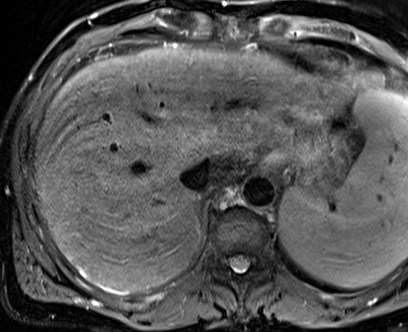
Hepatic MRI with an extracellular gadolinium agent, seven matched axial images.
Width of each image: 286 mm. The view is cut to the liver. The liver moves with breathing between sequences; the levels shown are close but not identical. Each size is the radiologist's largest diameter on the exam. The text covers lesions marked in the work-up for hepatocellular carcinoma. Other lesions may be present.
(1/7) Fat-suppressed T2. The 12 mm observation in segment 4 cannot be told from the liver on T2.
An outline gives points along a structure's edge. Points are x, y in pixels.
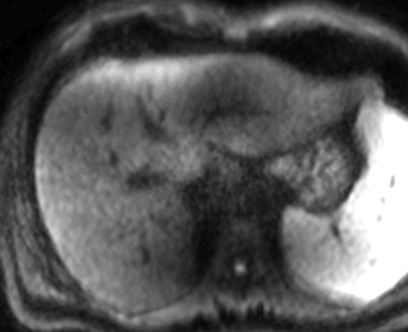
(2/7) Diffusion-weighted, high b-value, b600. The observation in segment 4 is not visible on high b-value diffusion.
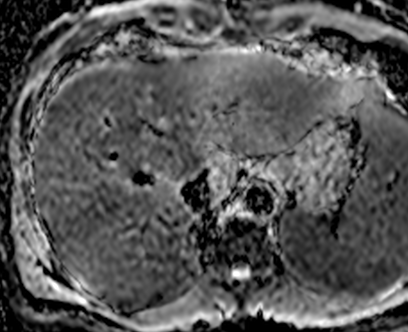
(3/7) Apparent diffusion coefficient map. The observation in segment 4 cannot be told from the liver on the ADC map.
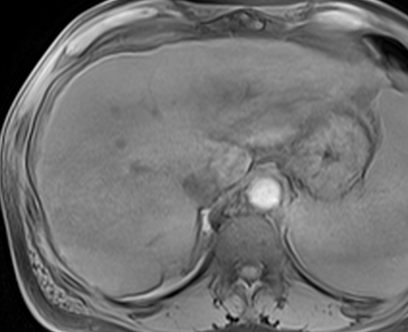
(4/7) Pre-contrast T1 with fat suppression. The observation in segment 4 has no correlate on pre-contrast T1.
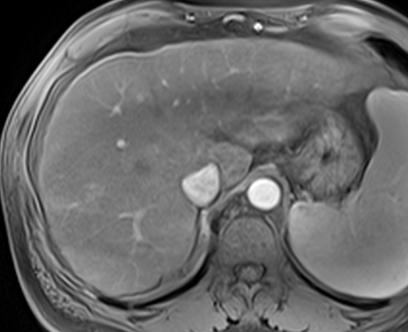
(5/7) Arterial phase T1 with fat suppression. The observation in segment 4 shows arterial phase hyperenhancement. The outline of the observation in segment 4 runs through 139,93 143,93 147,97 147,103 145,104 137,99.
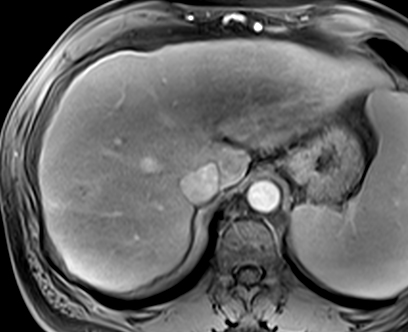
(6/7) T1 fat-sat after contrast, portal venous phase. The observation in segment 4 is partly darker than the liver in the portal venous phase (subtle washout). Outline of the observation in segment 4: 146,93 153,95 154,101 148,100 145,97.
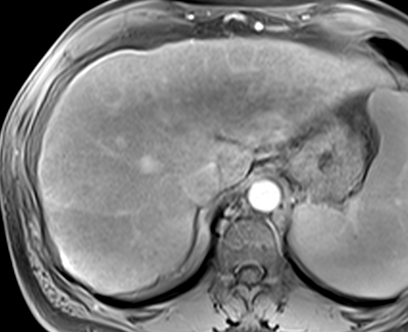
(7/7) T1 fat-sat after contrast, delayed phase. The observation in segment 4 is darker than the liver in the delayed phase (washout). Outline of the observation in segment 4: 145,90 153,90 153,98 149,102 143,100 143,92.
An enhancing capsule was recorded for this lesion. No restricted diffusion is seen. LI-RADS category LR-5 (definitely HCC). Diagnosed as hepatocellular carcinoma on imaging. Another marked finding is an 18 mm segment 7 observation (LR-5, HCC by imaging).